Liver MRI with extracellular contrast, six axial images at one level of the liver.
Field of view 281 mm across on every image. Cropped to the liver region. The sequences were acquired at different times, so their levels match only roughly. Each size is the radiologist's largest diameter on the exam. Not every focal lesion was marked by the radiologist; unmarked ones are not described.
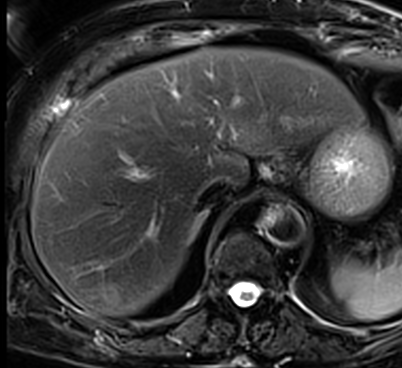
Image 1 of 6: T2 with fat suppression. An observation of 16 mm in segment 7 has high signal on T2.
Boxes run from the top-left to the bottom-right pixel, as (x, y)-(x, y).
Bounding box of the observation: (104, 284)-(118, 305).
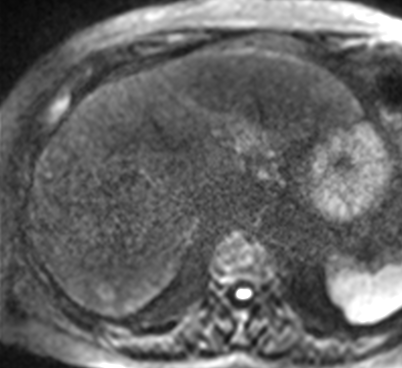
Image 2 of 6: DWI at high b-value (b = 800). The observation is hyperintense on high b-value diffusion. Position of the observation: (100, 285)-(113, 298).
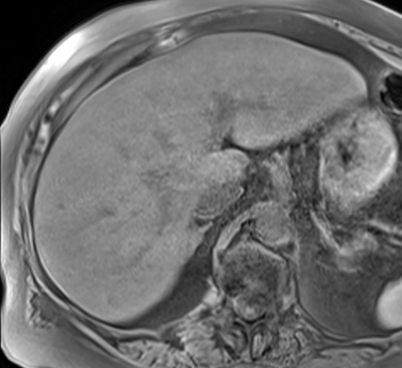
Image 3 of 6: Pre-contrast T1 with fat suppression. The observation is about isointense to the liver on pre-contrast T1. Position of the observation: (108, 294)-(117, 309).
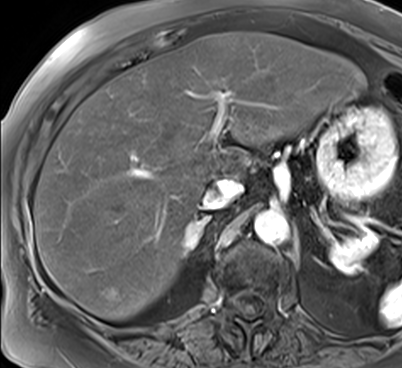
Image 4 of 6: T1 fat-sat after contrast, arterial phase. The observation is hyperenhancing in the arterial phase. Position of the observation: (103, 286)-(119, 302).
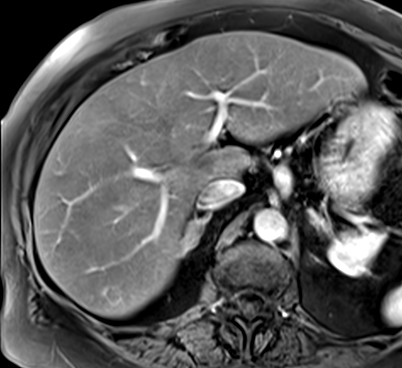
Image 5 of 6: T1 fat-sat after contrast, portal venous phase. The observation is about isointense to the liver in the portal venous phase and is bordered by an enhancing capsule. The observation lies within (104, 287)-(120, 305).
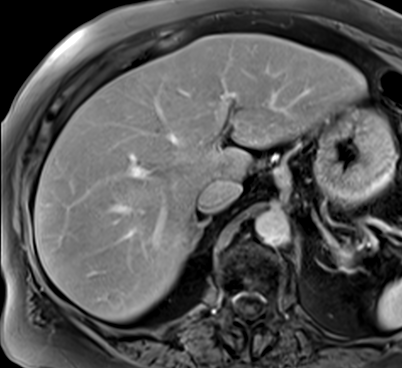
Image 6 of 6: Delayed phase T1 with fat suppression. The observation is about isointense to the liver in the delayed phase and has an enhancing capsule. Position of the observation: (108, 291)-(122, 308).
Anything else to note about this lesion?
Washout was recorded for this lesion and is subtle at most on these images.
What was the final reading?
16 mm segment 7 observation. Major LI-RADS features recorded: arterial phase hyperenhancement, washout and an enhancing capsule. Also recorded: fat in the lesion. LI-RADS LR-5. Diagnosed as hepatocellular carcinoma on imaging.